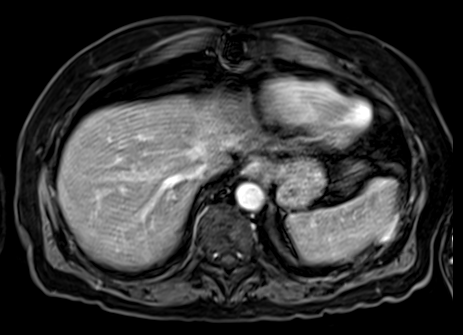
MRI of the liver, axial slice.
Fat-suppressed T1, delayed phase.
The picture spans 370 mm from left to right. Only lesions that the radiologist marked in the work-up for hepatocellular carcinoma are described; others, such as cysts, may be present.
Findings: This image shows an observation in segments 2 and 4. It is brighter than the liver in the delayed phase. It is cut away from its widest part here. The radiologist also recorded an enhancing capsule in the delayed phase. Washout in the delayed phase was recorded for this lesion but is not obvious on this image.
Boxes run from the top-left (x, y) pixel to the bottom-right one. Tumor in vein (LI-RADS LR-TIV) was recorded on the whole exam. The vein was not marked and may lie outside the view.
Position of the observation: (189, 126) to (223, 157).
IMPRESSION: Tissue diagnosis: well differentiated HCC.